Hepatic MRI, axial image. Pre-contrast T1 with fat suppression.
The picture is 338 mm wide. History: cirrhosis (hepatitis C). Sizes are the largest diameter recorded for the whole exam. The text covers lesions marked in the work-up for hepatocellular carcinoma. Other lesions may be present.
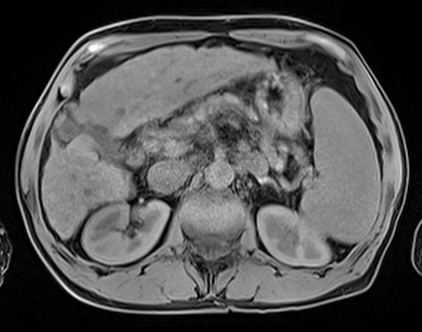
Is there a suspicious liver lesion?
29 mm observation in segment V. It has nearly the same signal as the liver on pre-contrast T1.
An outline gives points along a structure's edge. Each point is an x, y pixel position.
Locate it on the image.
Outline of the observation: 80,135 89,135 98,150 98,156 96,158 95,165 87,168 78,168 75,166 69,159 68,155 68,145.